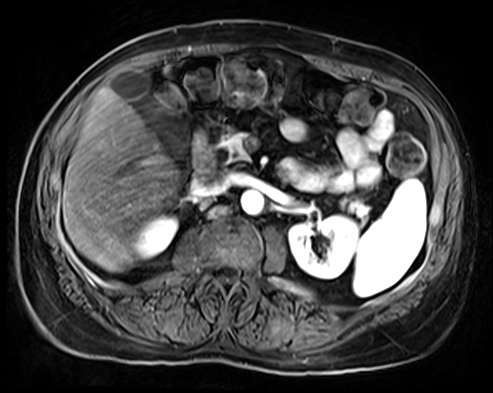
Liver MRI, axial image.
T1 fat-sat after contrast, arterial phase.
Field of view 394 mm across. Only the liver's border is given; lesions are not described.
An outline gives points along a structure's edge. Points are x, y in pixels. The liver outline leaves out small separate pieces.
The outline of the liver runs through 105,90 114,94 135,115 169,161 174,174 174,191 171,205 167,208 152,211 143,215 131,223 124,231 122,236 122,248 133,260 122,267 105,267 86,255 73,238 69,227 67,179 77,157 86,130.